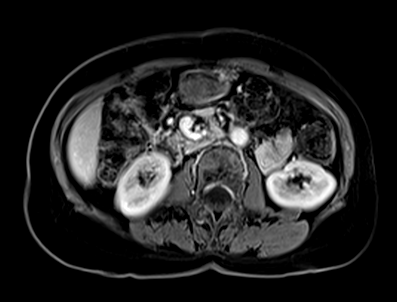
MRI of the liver, axial image.
Portal venous phase T1 with fat suppression.
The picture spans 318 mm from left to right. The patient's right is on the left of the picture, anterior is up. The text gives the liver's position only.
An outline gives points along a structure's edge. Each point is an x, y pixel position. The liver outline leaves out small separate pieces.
Liver outline: 99,99 100,130 97,139 97,167 95,169 94,182 88,185 82,183 72,169 71,162 69,160 68,138 75,120.